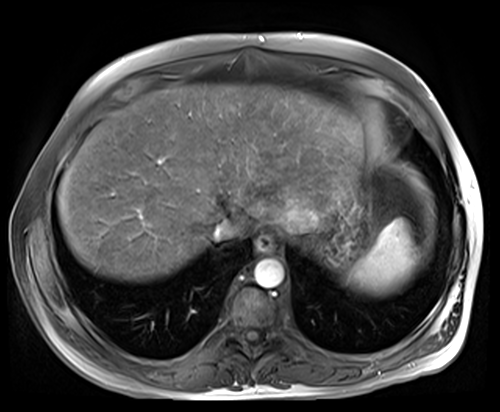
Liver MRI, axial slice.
T1 fat-sat after contrast, arterial phase.
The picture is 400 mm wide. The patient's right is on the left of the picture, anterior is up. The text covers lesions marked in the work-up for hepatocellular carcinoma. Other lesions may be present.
Reading: An observation of 28 mm in segment 2 is seen. It enhances more than the liver in the arterial phase.
Impression: On the whole exam it was read as LR-5 (definitely HCC). Diagnosed as hepatocellular carcinoma on imaging.